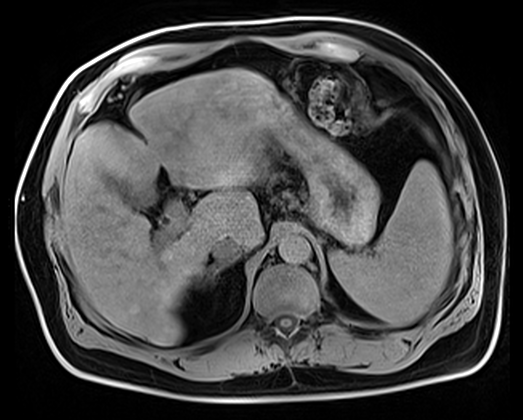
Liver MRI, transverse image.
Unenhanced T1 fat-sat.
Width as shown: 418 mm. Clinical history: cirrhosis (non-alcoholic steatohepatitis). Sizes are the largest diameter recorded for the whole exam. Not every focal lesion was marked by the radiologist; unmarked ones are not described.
32 mm segment IV observation. It can be seen on pre-contrast T1.
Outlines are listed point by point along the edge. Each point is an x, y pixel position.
Outline of the observation: 107,149 116,152 122,152 126,156 126,169 123,175 113,174 101,159 101,155.